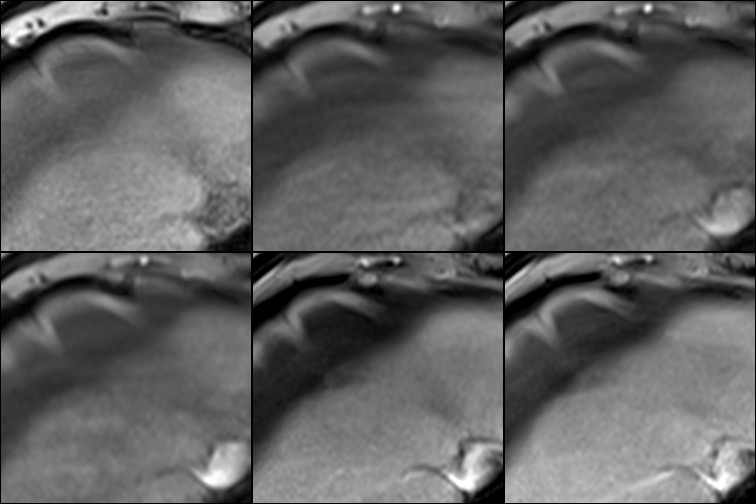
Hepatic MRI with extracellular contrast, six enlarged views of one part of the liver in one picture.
Top row, left to right: pre-contrast T1; first of three arterial acquisitions; arterial phase, second of three in one breath-hold. Bottom row: third of three arterial acquisitions; portal venous phase; delayed phase.
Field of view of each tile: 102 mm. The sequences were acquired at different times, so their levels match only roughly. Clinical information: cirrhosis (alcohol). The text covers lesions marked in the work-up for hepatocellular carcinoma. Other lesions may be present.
IMPRESSION: No hepatocellular carcinoma was diagnosed in this patient.